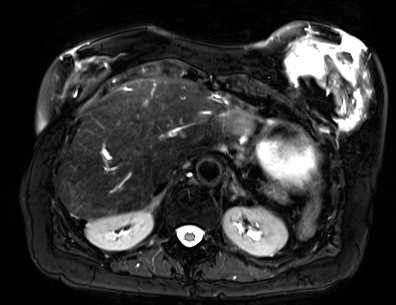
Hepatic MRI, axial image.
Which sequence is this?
T2 with fat suppression.
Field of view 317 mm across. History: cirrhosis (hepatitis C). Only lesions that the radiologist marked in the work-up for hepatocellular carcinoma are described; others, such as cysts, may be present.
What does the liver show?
There is a 3.2 cm mass in the liver. It has high signal on T2. This slice passes off its center.
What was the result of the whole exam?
Reading of the full exam: LR-5 (definitely HCC). Biopsy showed moderately differentiated hepatocellular carcinoma.